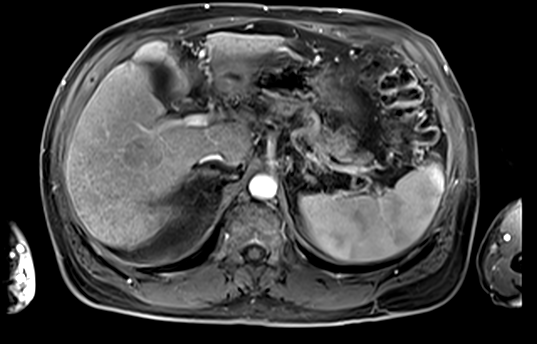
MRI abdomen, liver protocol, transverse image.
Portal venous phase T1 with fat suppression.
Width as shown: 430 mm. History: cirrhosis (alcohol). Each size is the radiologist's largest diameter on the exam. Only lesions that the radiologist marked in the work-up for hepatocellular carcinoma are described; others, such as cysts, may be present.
This image shows a 3.4 cm lesion in segment V. It shows washout in the portal venous phase. The radiologist also recorded an enhancing capsule in the portal venous phase.
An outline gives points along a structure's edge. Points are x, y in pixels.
Outline of the lesion: 144,136 150,136 158,141 162,150 162,161 160,165 148,170 131,168 124,161 126,143 131,139 142,138. Reading of the full exam: LI-RADS LR-5. Biopsy showed well differentiated hepatocellular carcinoma.